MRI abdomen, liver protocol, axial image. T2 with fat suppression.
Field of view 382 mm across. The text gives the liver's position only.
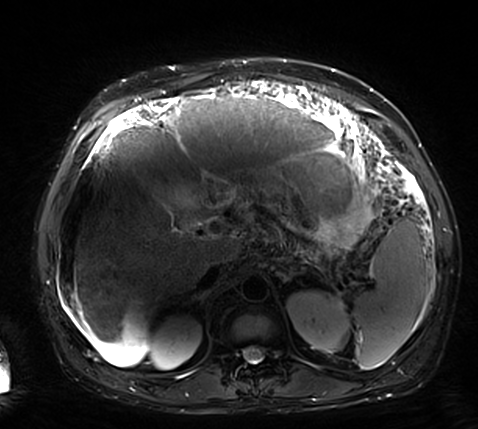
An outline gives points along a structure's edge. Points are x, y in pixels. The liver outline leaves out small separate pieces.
The outline of the liver runs through 137,130 155,130 173,136 181,149 198,164 198,172 203,181 203,185 194,194 172,203 170,207 170,221 167,227 167,233 175,239 189,242 191,244 211,245 217,242 232,242 236,244 236,253 229,257 220,258 210,262 198,277 186,288 170,291 168,293 144,294 129,300 123,307 117,332 109,335 101,332 95,326 88,314 84,297 82,295 81,284 79,281 82,232 84,230 85,216 87,214 88,207 95,195 96,188 104,175 104,171 112,153 123,136. Another part of it: 226,103 270,106 272,108 286,111 298,119 323,130 326,134 326,140 317,146 305,147 296,151 287,152 257,165 234,166 232,168 212,171 185,149 179,136 182,132 185,113 191,106 224,105.